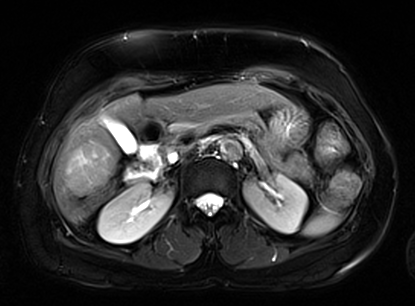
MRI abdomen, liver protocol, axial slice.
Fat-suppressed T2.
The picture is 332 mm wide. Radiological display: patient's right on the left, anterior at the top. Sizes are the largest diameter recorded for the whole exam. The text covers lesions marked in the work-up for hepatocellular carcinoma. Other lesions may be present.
- Findings: 47 mm segment 5 mass. It has high signal on T2.
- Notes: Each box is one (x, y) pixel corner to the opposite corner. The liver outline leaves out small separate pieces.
- Position: Position of the mass: (64, 141) to (116, 195).
- Impression: With all sequences, the radiologist's category is LR-5 (definitely HCC). Biopsy showed well differentiated hepatocellular carcinoma.
Bounding box of the liver: (105, 86) to (294, 132). Another part of it: (54, 118) to (119, 221).